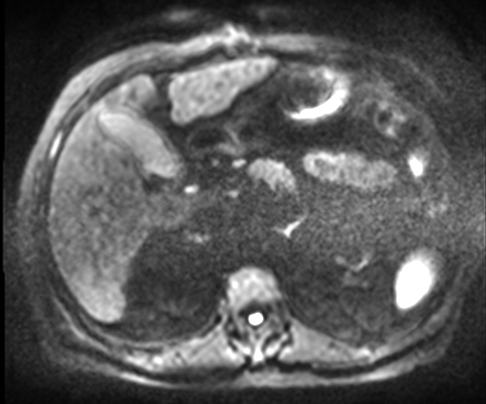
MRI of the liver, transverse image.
DWI at high b-value (b = 800).
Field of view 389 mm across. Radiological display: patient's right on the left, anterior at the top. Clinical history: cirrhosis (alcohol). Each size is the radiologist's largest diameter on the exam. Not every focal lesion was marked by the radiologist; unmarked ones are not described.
Impression: No hepatocellular carcinoma was diagnosed in this patient.